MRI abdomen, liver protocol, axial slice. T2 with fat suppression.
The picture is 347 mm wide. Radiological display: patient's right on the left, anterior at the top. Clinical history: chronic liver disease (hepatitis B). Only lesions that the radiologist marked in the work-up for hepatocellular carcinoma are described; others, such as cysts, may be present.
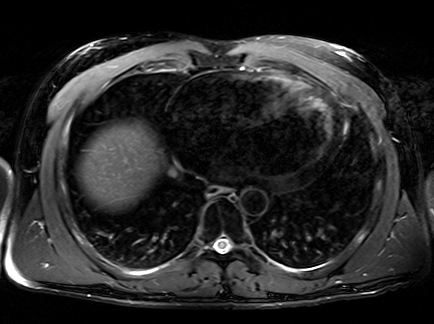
Impression: This patient had no HCC.
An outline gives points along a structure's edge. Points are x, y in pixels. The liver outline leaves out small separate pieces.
Liver outline: 118,124 139,124 151,131 160,142 162,166 156,182 144,196 122,208 105,208 103,206 93,204 87,198 79,179 79,169 86,151 90,147 93,139 105,129.